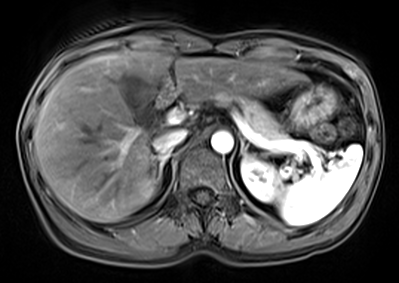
MRI abdomen, liver protocol, axial image.
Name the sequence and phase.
T1 fat-sat after contrast, arterial phase.
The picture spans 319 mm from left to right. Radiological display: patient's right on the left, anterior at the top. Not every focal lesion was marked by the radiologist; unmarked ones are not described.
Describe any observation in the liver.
This image shows an 18 mm segment 3 nodule. It enhances more than the liver in the arterial phase. This slice passes off its center.
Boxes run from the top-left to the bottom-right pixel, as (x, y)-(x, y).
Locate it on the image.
The nodule lies within (215, 92)-(229, 106).
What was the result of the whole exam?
Reading of the full exam: LR-5 (definitely HCC). Biopsy: moderately differentiated hepatocellular carcinoma.